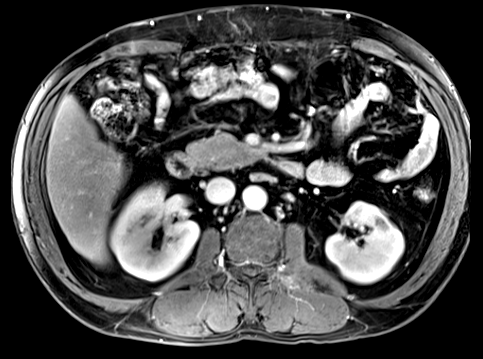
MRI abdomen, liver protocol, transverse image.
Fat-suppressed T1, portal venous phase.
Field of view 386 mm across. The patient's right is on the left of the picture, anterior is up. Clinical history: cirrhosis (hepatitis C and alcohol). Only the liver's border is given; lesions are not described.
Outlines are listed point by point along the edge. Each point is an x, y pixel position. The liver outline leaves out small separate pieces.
The liver's border passes through 70,97 76,105 78,112 88,124 94,138 102,146 116,154 123,166 123,176 113,197 106,219 103,261 81,253 70,241 63,222 60,219 58,210 54,204 54,198 50,189 49,160 53,133 66,99.